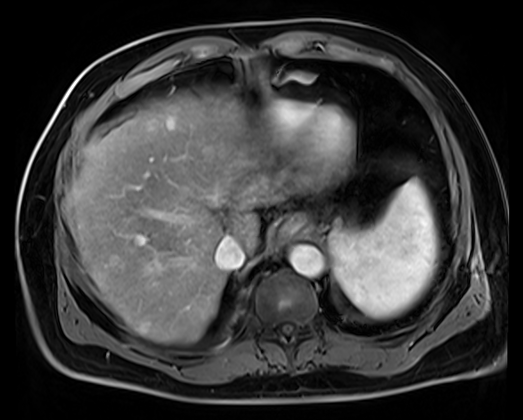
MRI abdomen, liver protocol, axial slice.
Fat-suppressed T1, arterial phase.
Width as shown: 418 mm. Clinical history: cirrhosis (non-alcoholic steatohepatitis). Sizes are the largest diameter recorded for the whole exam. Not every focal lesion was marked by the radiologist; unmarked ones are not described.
Description: A segment II nodule is seen. It shows arterial phase hyperenhancement. It is cut away from its widest part here.
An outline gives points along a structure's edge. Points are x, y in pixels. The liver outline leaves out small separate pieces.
Liver outline: 212,102 224,103 231,108 237,125 240,142 249,161 261,179 263,187 244,194 241,197 238,218 221,226 216,231 208,246 208,270 213,276 223,276 223,279 212,299 208,313 199,327 188,336 160,336 142,330 130,322 122,312 118,302 105,285 82,239 79,228 79,192 92,161 97,154 120,133 154,114 179,106.